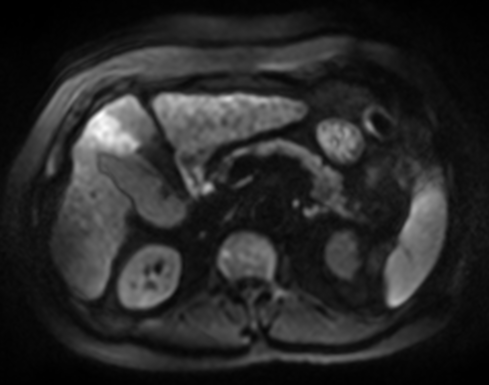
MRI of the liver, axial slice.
Diffusion-weighted, high b-value, b800.
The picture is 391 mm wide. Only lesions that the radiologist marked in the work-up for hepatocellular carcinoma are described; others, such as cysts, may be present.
Findings: There is a 45 mm mass in segment IV. It is brighter than the liver on high b-value diffusion.
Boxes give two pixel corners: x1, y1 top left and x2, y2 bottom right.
The mass lies within x1=91 y1=114 x2=138 y2=154.
IMPRESSION: Reading of the full exam: LI-RADS LR-5. Diagnosed as hepatocellular carcinoma on imaging.